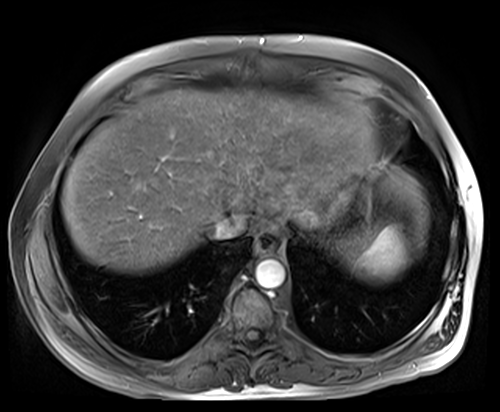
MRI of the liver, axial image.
Fat-suppressed T1, arterial phase.
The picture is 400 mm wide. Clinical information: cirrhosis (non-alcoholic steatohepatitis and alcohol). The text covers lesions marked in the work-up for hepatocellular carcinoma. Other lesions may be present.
FINDINGS: This image shows a 28 mm segment II nodule. It shows arterial phase hyperenhancement. This slice passes off its center.
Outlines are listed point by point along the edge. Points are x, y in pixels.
The outline of the nodule runs through 304,211 310,211 315,213 317,216 317,223 313,228 306,228 296,220 295,214.